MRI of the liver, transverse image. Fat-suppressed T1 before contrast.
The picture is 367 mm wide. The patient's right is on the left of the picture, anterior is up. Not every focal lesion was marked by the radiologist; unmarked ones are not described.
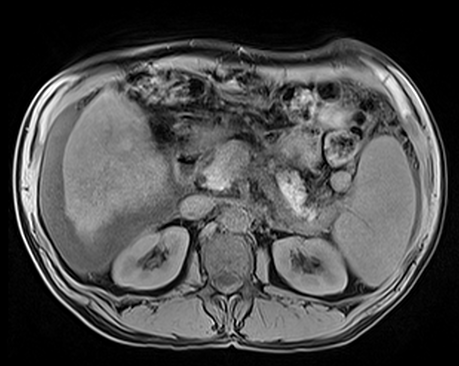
- Findings: This image shows a lesion of 1.8 cm in segment 5. It is mildly hyperintense on pre-contrast T1. This slice passes off its center.
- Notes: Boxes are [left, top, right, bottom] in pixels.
- Position: The lesion lies within [121, 141, 131, 149].